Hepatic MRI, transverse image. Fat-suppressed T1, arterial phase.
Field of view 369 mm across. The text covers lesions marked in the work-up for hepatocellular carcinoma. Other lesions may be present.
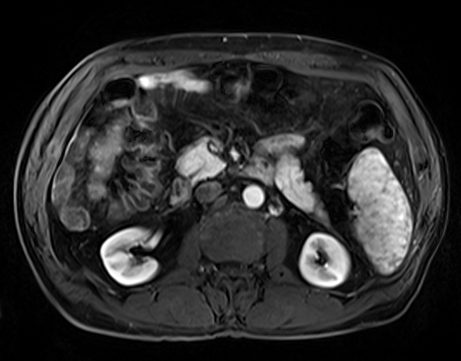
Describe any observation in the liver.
This image shows a lesion of 2.3 cm in segment 6. It shows arterial phase hyperenhancement. This slice passes off its center.
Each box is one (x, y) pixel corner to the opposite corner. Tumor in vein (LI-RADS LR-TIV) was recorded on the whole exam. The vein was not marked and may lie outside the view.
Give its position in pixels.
The lesion lies within (88, 185) to (104, 199).
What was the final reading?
Recorded as hepatocellular carcinoma.